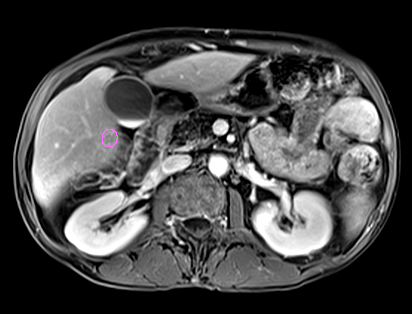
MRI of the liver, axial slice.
T1 fat-sat after contrast, delayed phase.
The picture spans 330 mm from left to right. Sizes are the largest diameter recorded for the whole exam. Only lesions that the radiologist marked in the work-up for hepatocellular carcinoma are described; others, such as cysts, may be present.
- Findings: A 15 mm lesion in segment 5 is seen. It has nearly the same signal as the liver in the delayed phase. It is cut away from its widest part here.
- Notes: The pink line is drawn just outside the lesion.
- Impression: With all sequences, the radiologist's category is LI-RADS category LR-4 (probably HCC). Tissue diagnosis: moderately differentiated HCC.